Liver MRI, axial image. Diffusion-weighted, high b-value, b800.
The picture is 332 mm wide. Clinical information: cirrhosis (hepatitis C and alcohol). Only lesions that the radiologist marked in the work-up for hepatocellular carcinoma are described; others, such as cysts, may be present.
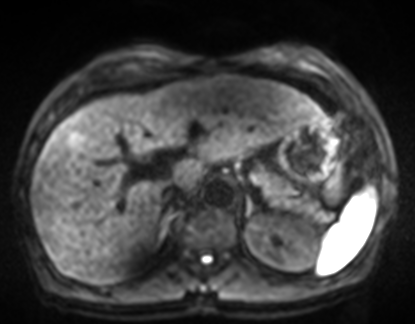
- Findings: A 2.2 cm observation in segment 5 is seen. It has high signal on high b-value diffusion.
- Impression: Reading of the full exam: LI-RADS category LR-5 (definitely HCC). Biopsy showed poorly differentiated hepatocellular carcinoma.